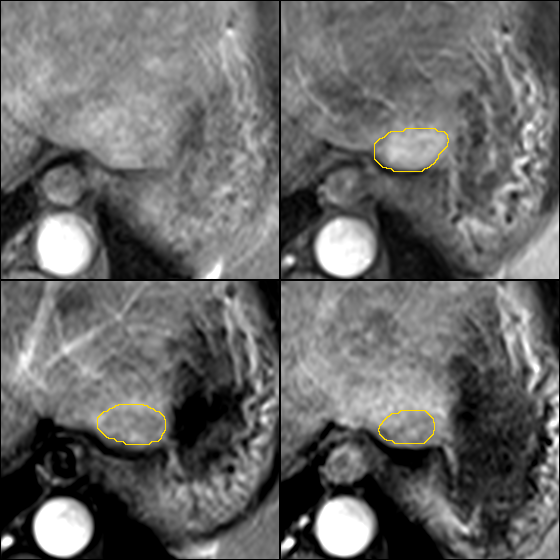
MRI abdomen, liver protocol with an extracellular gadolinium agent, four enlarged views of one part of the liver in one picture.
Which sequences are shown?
Top row, left to right: pre-contrast T1; arterial phase. Bottom row: portal venous phase; delayed phase.
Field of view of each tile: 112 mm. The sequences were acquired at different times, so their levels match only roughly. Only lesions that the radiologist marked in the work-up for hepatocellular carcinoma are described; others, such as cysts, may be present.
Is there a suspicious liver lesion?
There is a 2.8 cm observation in segment II. It enhances more than the liver in the arterial phase. It is about isointense to the liver in the portal venous phase and has an enhancing capsule. It washes out in the delayed phase. It cannot be told from the liver on pre-contrast T1.
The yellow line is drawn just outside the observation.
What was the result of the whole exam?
Observation of 2.8 cm in segment II. Major features: arterial phase hyperenhancement, washout and an enhancing capsule. LI-RADS category LR-5 (definitely HCC). Diagnosed as hepatocellular carcinoma on imaging.